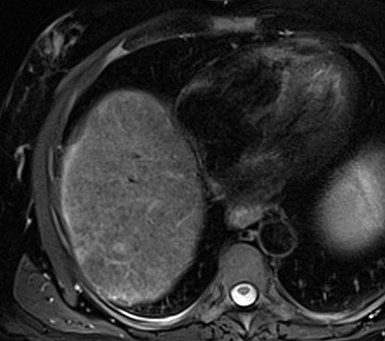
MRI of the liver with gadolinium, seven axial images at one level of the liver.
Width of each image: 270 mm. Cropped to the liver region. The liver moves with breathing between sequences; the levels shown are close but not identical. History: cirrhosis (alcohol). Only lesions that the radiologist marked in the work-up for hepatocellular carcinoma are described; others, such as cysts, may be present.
Image 1: T2 with fat suppression. A lesion of 13 mm in segment 7 has high signal on T2.
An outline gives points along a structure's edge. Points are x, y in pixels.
The outline of the lesion runs through (114, 243) (123, 244) (124, 250) (122, 252) (116, 252) (113, 249).
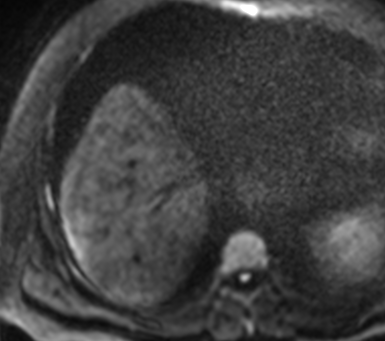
Image 2: DWI at high b-value (b = 800 s/mm²). The lesion has no correlate on high b-value diffusion.
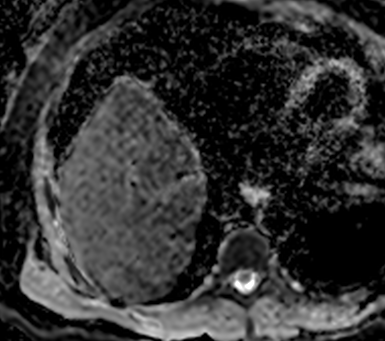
Image 3: Apparent diffusion coefficient map. The lesion is not visible on the ADC map.
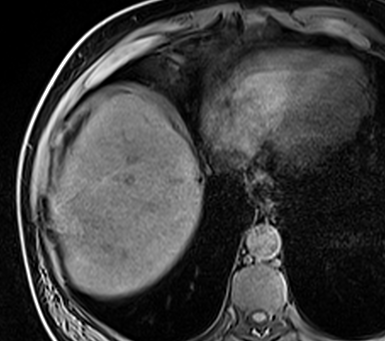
Image 4: Unenhanced T1 fat-sat. The lesion is hypointense on pre-contrast T1. Outline of the lesion: (104, 243) (108, 243) (113, 247) (109, 253) (103, 251) (101, 245).
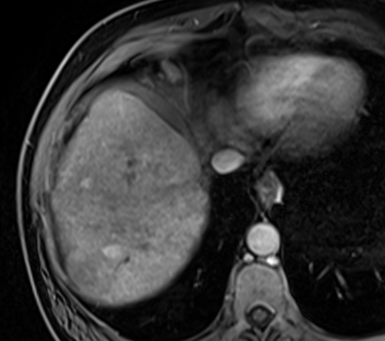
Image 5: Arterial phase T1 with fat suppression. The lesion shows arterial phase hyperenhancement. The outline of the lesion runs through (108, 246) (118, 246) (120, 253) (113, 257) (109, 257) (105, 253) (105, 249).
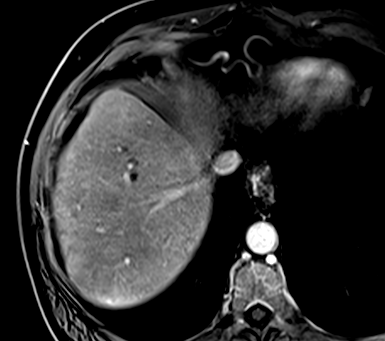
Image 6: T1 fat-sat after contrast, portal venous phase. The lesion does not wash out in the portal venous phase and shows no capsule. Outline of the lesion: (106, 247) (115, 249) (115, 258) (108, 258) (104, 254).
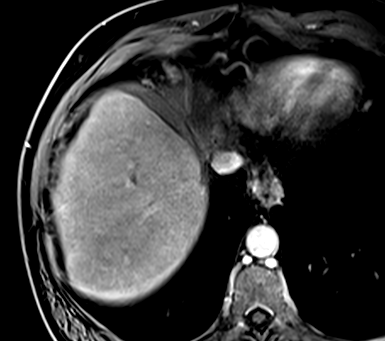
Image 7: T1 fat-sat after contrast, delayed phase. The lesion cannot be told from the liver in the delayed phase.
Findings: There is no restricted diffusion.
IMPRESSION: 13 mm lesion in segment 7. LI-RADS LR-2. Recorded as a hemangioma.